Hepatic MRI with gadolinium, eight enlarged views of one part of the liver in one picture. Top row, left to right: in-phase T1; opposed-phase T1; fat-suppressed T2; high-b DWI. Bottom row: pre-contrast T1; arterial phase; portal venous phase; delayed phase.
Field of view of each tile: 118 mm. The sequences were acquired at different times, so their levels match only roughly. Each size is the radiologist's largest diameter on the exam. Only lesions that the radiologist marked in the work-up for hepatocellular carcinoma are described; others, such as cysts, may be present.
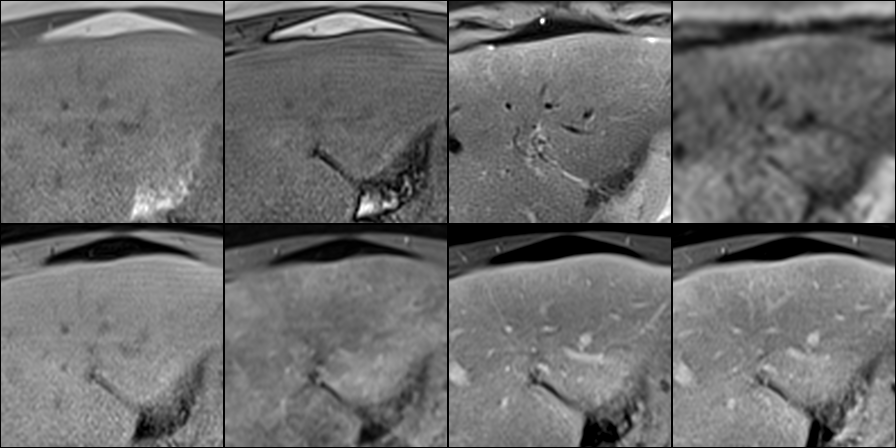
No hepatocellular carcinoma was diagnosed in this patient. The liver is cirrhotic.